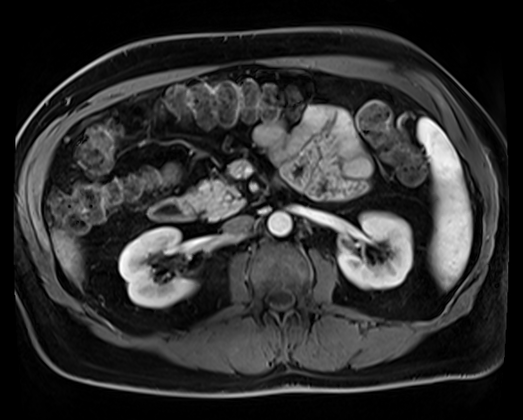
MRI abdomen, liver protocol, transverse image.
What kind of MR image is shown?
Arterial phase T1 with fat suppression.
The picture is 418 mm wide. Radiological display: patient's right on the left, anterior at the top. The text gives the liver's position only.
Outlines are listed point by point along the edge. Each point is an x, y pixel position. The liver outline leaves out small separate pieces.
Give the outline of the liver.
The outline of the liver runs through (56, 234) (64, 235) (68, 240) (77, 262) (76, 272) (72, 271) (65, 263) (55, 242).